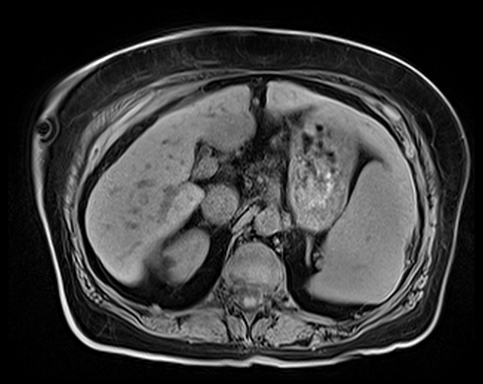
MRI abdomen, liver protocol, axial slice.
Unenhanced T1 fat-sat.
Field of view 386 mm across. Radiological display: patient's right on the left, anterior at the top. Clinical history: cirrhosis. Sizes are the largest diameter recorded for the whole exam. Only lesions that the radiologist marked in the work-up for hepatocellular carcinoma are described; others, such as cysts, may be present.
- Findings: Lesion of 44 mm in segment IV. It has low signal on pre-contrast T1.
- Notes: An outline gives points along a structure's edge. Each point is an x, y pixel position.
- Position: Outline of the lesion: (240, 111) (246, 111) (252, 118) (251, 135) (243, 143) (238, 144) (231, 149) (218, 149) (207, 138) (207, 128) (216, 118) (236, 114).
- Impression: Reading of the full exam: LR-5, definitely HCC. HCC by imaging criteria.